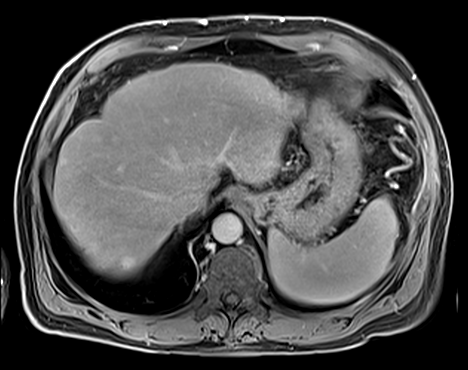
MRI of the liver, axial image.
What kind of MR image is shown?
Fat-suppressed T1, delayed phase.
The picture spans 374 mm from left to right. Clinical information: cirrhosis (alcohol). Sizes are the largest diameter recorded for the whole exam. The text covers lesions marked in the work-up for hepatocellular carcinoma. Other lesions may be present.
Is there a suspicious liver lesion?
A 12 mm lesion in segment VIII is seen. It shows no washout in the delayed phase and shows no capsule. It is cut away from its widest part here. There is a lesion of 15 mm in segment VII. It stays brighter than the liver in the delayed phase (no washout) and shows no capsule.
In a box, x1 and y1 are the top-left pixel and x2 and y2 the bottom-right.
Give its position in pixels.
The lesion in segment VIII lies within x1=94 y1=136 x2=101 y2=139. Position of the lesion in segment VII: x1=121 y1=256 x2=135 y2=267.
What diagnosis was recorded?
Whole exam. The lesion in segment VIII: LR-2, hemangioma. The lesion in segment VII: LR-2, hemangioma.